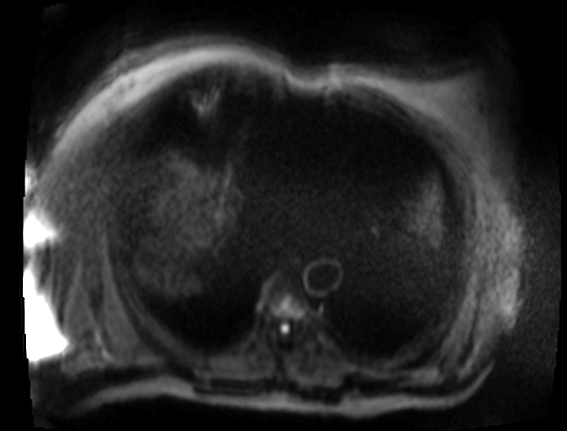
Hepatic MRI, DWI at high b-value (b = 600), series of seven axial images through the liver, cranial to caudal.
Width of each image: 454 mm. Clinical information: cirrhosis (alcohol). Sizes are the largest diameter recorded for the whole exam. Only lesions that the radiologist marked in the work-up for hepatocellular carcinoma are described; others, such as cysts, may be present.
Image 1
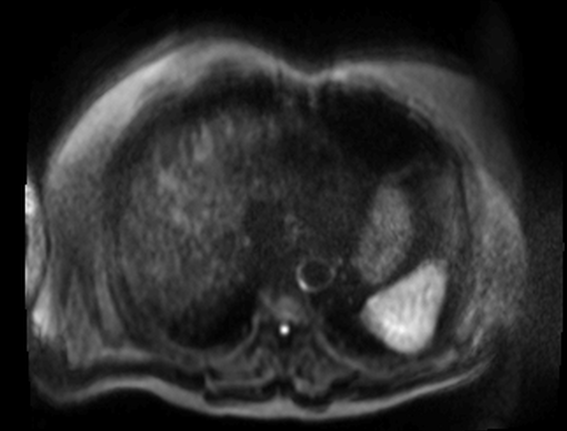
Image 2
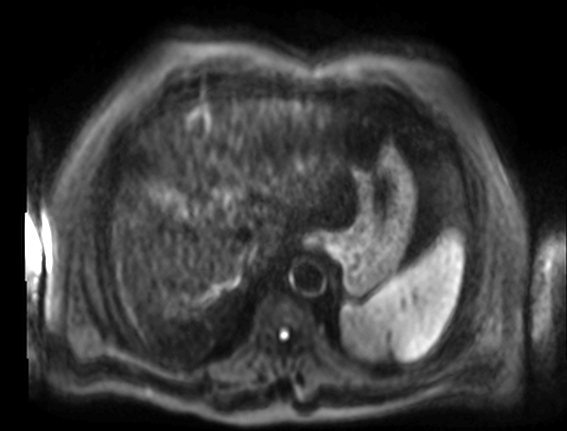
Image 3
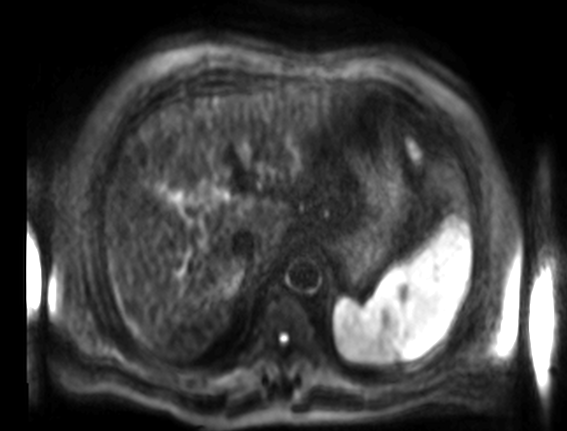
Image 4
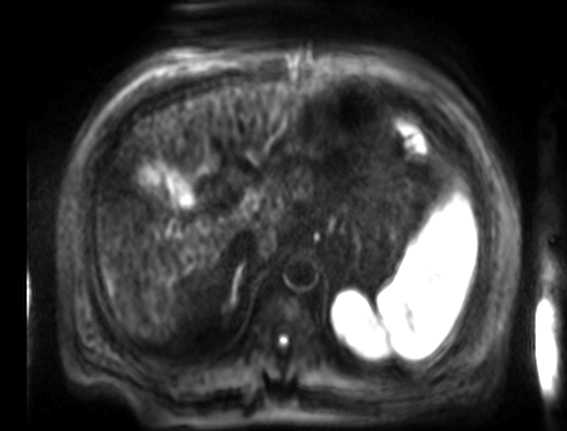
Image 5
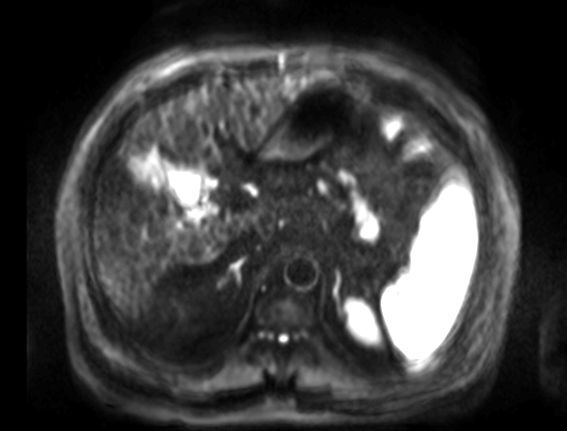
Image 6: A lesion of 48 mm in segment 5 is much brighter than the liver on high b-value diffusion.
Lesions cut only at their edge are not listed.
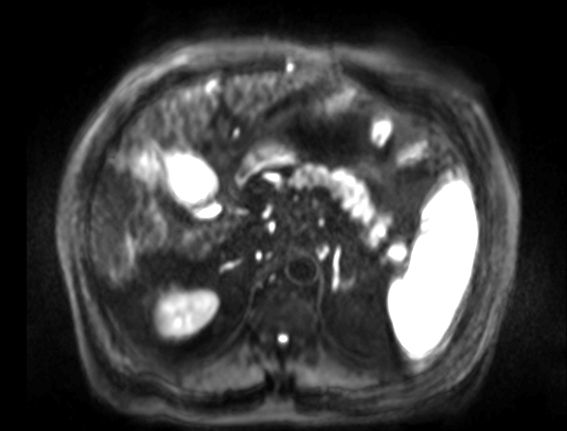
Image 7: The lesion is seen again.
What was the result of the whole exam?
Marked on the whole exam (one): 48 mm segment 5 lesion, LR-5, biopsy-proven HCC. Single tumor, early stage by the Barcelona criteria. Background liver as recorded for the exam: extensive cirrhotic distortion, a nodular contour and varices as a sign of portal hypertension.